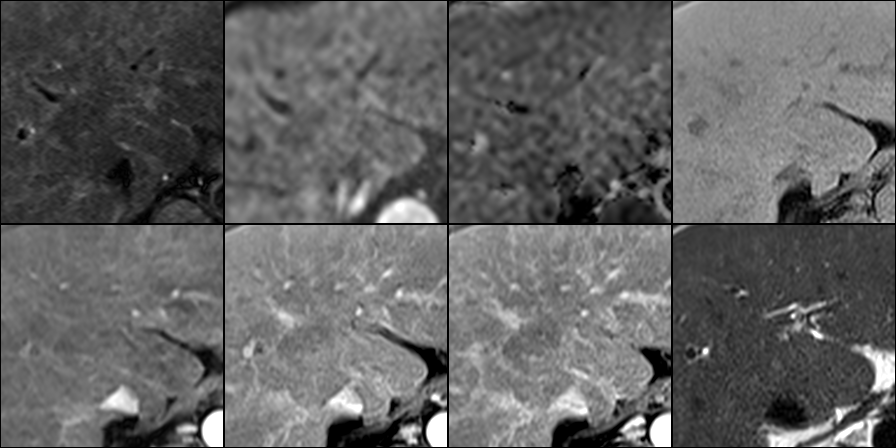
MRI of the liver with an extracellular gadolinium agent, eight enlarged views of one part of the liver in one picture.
Tiles from left to right. Upper row: fat-suppressed T2; high-b DWI; ADC map; pre-contrast T1. Lower row: arterial phase; portal venous phase; delayed phase; T2 HASTE.
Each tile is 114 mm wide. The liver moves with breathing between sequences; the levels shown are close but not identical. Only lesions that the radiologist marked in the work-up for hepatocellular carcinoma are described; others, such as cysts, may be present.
No HCC was found on this exam. Known cirrhosis.